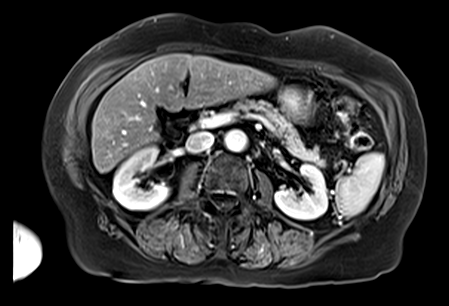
MRI of the liver, axial slice.
Portal venous phase T1 with fat suppression.
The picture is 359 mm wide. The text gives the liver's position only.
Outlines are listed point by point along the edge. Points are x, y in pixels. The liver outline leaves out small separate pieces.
The outline of the liver runs through 169,53 181,53 189,56 212,56 220,59 224,63 246,66 256,71 266,71 278,82 278,85 273,89 265,90 263,92 238,96 224,101 208,102 206,104 198,105 196,108 181,107 178,110 169,111 162,109 160,111 162,140 159,142 143,142 138,144 132,148 107,175 101,175 96,167 95,157 92,156 92,124 98,103 111,89 111,87 114,86 114,84 122,81 136,68 153,57.